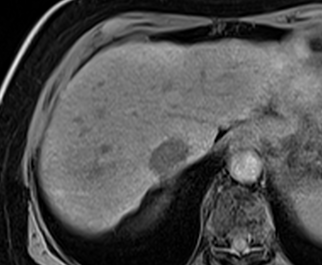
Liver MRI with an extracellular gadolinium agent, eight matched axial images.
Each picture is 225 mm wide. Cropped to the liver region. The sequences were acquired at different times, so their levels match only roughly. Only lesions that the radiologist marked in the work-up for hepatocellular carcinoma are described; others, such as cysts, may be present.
Image 1 of 8: Pre-contrast T1 with fat suppression. A lesion of 16 mm in segment 4 is slightly brighter than the liver on pre-contrast T1.
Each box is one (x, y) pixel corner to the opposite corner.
Bounding box of the lesion: (167, 93) to (181, 102).
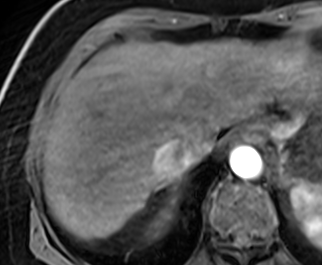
Image 2 of 8: Arterial phase, first of three in one breath-hold.
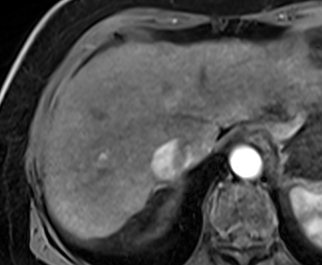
Image 3 of 8: Second of three arterial acquisitions.
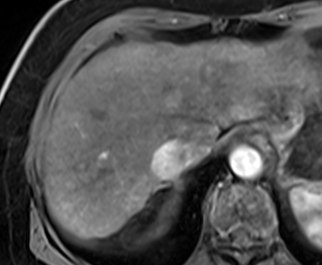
Image 4 of 8: Third of three arterial acquisitions. The lesion is brighter than the liver in the arterial phase. Position of the lesion: (165, 90) to (180, 107).
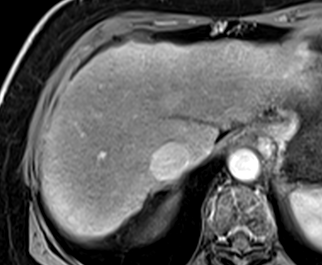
Image 5 of 8: T1 fat-sat after contrast, portal venous phase. The lesion is not visible in the portal venous phase.
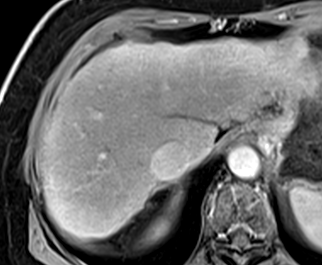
Image 6 of 8: Fat-suppressed T1, delayed phase. The lesion has no correlate in the delayed phase.
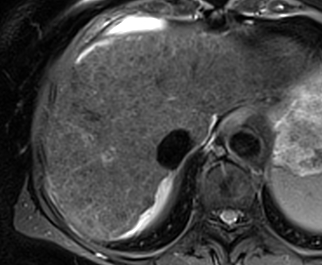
Image 7 of 8: T2 fat-sat. The lesion has no correlate on T2.
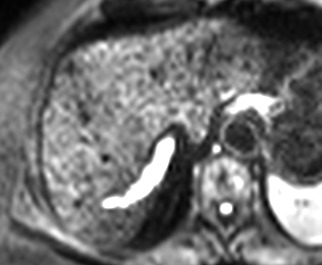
Image 8 of 8: Diffusion-weighted, high b-value, b800. The lesion has no correlate on high b-value diffusion.
Summary: 16 mm segment 4 lesion. LR-3, intermediate probability of malignancy. Recorded as a presumed dysplastic nodule; not diagnosed as HCC.